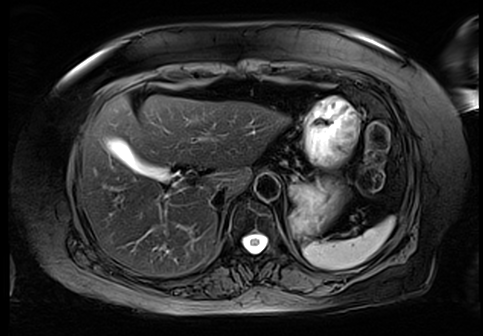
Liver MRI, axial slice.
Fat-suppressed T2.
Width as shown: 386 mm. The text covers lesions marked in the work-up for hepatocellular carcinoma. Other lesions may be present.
No HCC was found on this exam. No cirrhosis was recorded.
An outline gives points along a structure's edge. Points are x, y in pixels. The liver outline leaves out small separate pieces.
Liver outline: (119, 95) (127, 96) (131, 114) (139, 125) (141, 123) (142, 104) (152, 96) (211, 104) (238, 102) (261, 107) (289, 118) (289, 121) (269, 136) (260, 150) (249, 161) (235, 162) (228, 165) (191, 161) (159, 161) (147, 152) (132, 146) (124, 138) (112, 133) (105, 133) (105, 146) (114, 159) (125, 169) (155, 180) (162, 191) (196, 185) (206, 176) (228, 168) (240, 166) (248, 168) (248, 180) (242, 188) (228, 197) (226, 197) (225, 187) (217, 190) (213, 195) (210, 204) (216, 214) (214, 245) (207, 259) (189, 271) (174, 274) (149, 274) (124, 266) (107, 252) (84, 209) (81, 198) (84, 149) (101, 110).